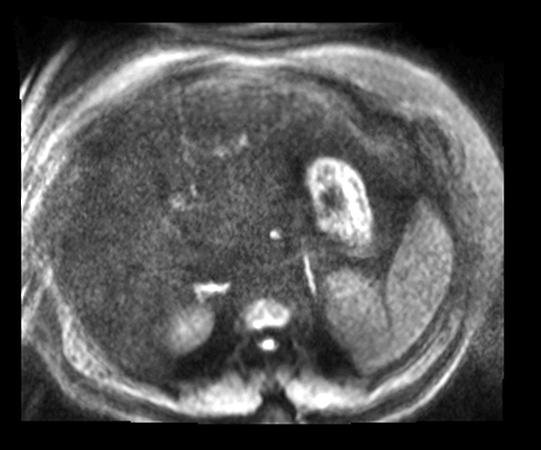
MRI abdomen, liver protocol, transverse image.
DWI at high b-value (b = 600).
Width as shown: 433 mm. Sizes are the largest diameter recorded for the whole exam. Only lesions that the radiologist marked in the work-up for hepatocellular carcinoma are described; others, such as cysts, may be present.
Impression: No HCC was found on this exam. Background: cirrhosis.